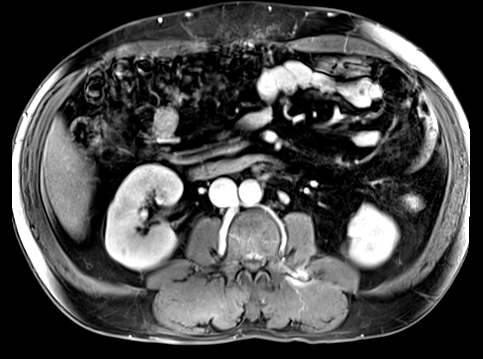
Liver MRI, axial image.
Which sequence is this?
T1 fat-sat after contrast, portal venous phase.
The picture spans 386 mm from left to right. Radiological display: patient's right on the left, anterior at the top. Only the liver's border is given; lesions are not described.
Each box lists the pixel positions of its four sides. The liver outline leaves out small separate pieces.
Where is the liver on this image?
The liver lies within left=46, top=121, right=90, bottom=234.